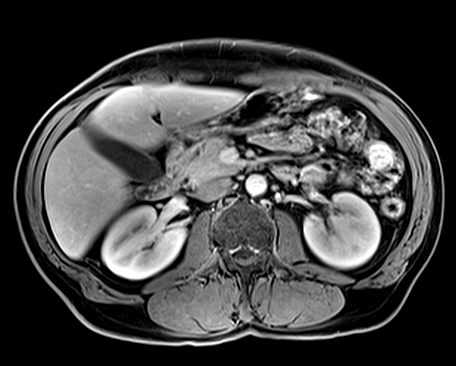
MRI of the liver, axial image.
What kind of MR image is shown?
T1 fat-sat after contrast, portal venous phase.
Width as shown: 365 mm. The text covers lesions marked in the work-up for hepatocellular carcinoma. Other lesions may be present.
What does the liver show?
This patient had no HCC. Chronic liver disease without cirrhosis.
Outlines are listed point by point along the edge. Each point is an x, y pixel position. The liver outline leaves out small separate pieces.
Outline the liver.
The liver's border passes through (78, 129) (88, 149) (93, 154) (110, 163) (127, 179) (129, 185) (128, 199) (126, 203) (111, 221) (95, 234) (81, 258) (69, 255) (66, 249) (59, 242) (48, 213) (47, 197) (45, 195) (47, 190) (48, 162) (60, 143). A separate part of the liver in this plane: (149, 86) (198, 87) (200, 89) (243, 93) (245, 95) (236, 104) (225, 110) (202, 117) (194, 122) (184, 122) (166, 126) (162, 129) (166, 132) (166, 137) (150, 147) (108, 134) (99, 125) (96, 125) (91, 121) (92, 112) (111, 96) (124, 89).